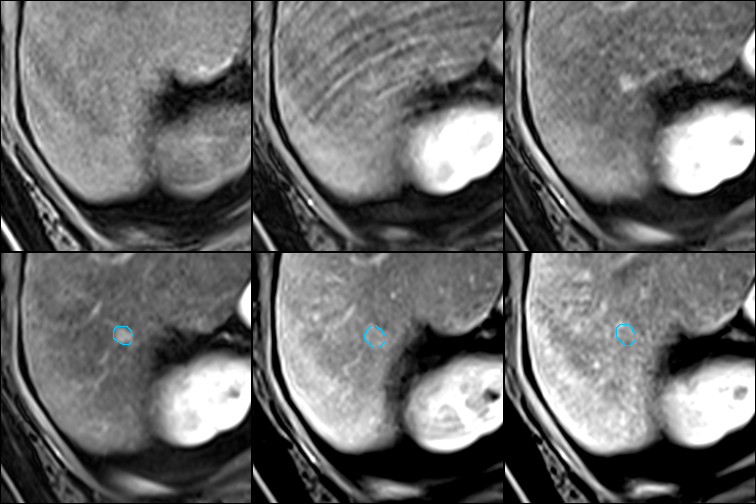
MRI abdomen, liver protocol with gadolinium, six enlarged views of one part of the liver in one picture.
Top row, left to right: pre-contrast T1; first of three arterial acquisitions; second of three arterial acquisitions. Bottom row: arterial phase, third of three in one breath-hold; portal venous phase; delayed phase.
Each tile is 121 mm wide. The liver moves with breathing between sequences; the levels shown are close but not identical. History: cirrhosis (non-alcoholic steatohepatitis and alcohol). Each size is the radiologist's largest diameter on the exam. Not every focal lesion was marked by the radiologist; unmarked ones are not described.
Description: This image shows a lesion of 1.2 cm in segment 6. It enhances more than the liver in the arterial phase. It is about isointense to the liver in the portal venous phase and has no enhancing capsule. It has nearly the same signal as the liver in the delayed phase. It has no correlate on pre-contrast T1. Washout was recorded for this lesion and is subtle at most on these views. These views pass off its widest part.
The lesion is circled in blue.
Impression: 1.2 cm segment 6 lesion. Major LI-RADS features recorded: arterial phase hyperenhancement and washout. LI-RADS LR-5. HCC by imaging criteria.